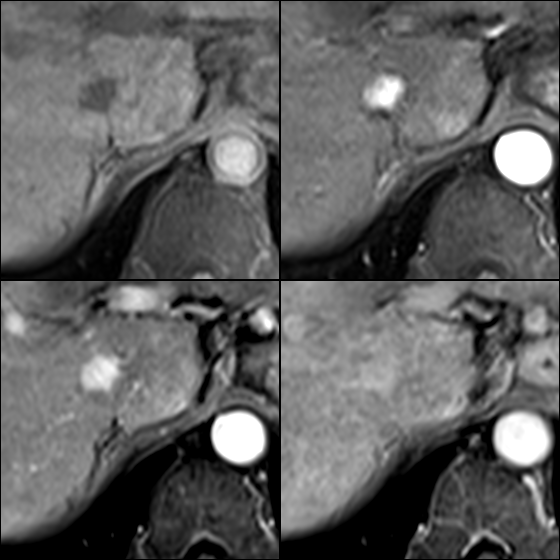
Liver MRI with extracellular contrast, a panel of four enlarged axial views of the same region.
Top row, left to right: pre-contrast T1; arterial phase. Bottom row: portal venous phase; delayed phase.
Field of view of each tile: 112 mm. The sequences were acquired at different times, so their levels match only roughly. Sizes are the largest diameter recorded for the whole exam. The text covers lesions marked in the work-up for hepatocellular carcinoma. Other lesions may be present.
There is a 17 mm lesion in segment I. It is about isointense to the liver on pre-contrast T1. It shows arterial phase hyperenhancement. It remains hyperintense to the liver in the portal venous phase without washout. It is brighter than the liver in the delayed phase. An enhancing capsule in the delayed phase was recorded for this lesion. Washout in the delayed phase was recorded for this lesion but is not obvious on these views.
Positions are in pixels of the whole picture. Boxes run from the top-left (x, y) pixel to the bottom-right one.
On the pre-contrast T1 tile, the lesion lies within (156, 106) to (178, 131). Major LI-RADS features recorded: arterial phase hyperenhancement, washout and an enhancing capsule. LR-5 (definitely HCC). HCC by imaging criteria.